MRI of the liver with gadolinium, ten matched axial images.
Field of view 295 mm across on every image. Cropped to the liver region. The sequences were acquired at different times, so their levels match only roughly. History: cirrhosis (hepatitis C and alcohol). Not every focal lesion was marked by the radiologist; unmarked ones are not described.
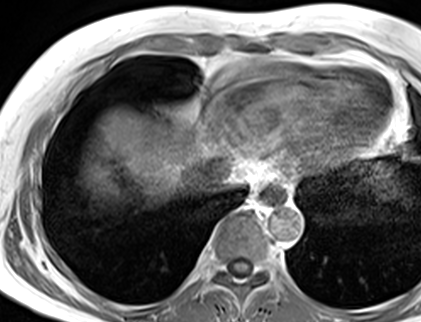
(1/10) T1 in-phase.
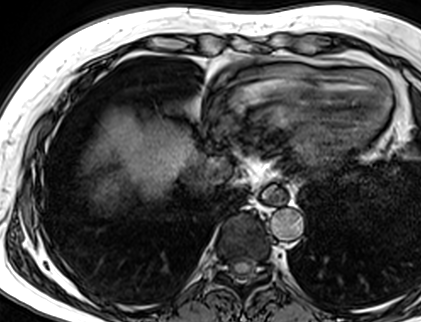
(2/10) T1 out-of-phase.
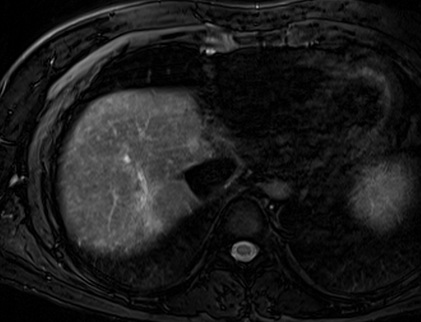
(3/10) T2 with fat suppression. A 12 mm observation in segment 4 has high signal on T2.
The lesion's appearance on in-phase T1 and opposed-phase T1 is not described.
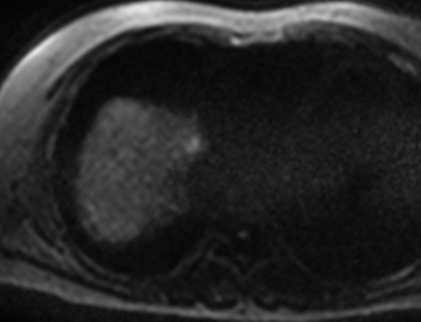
(4/10) DWI at high b-value, b800. The observation is brighter than the liver on high b-value diffusion.
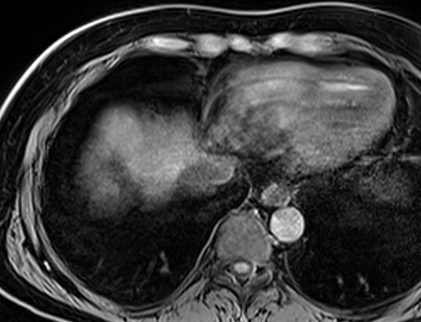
(5/10) Fat-suppressed T1 before contrast. The observation has no correlate on pre-contrast T1.
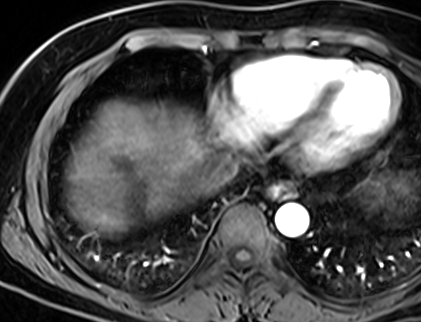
(6/10) Arterial phase, first of three in one breath-hold.
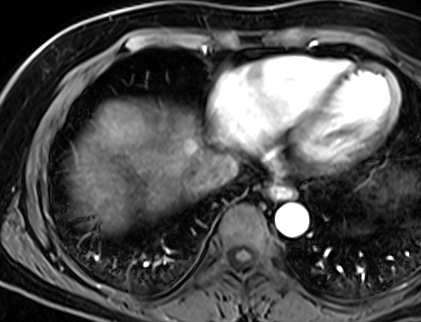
(7/10) Arterial phase, second of three in one breath-hold.
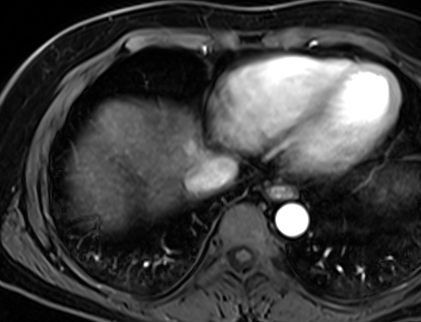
(8/10) Arterial phase, third of three in one breath-hold. The observation enhances more than the liver in the arterial phase.
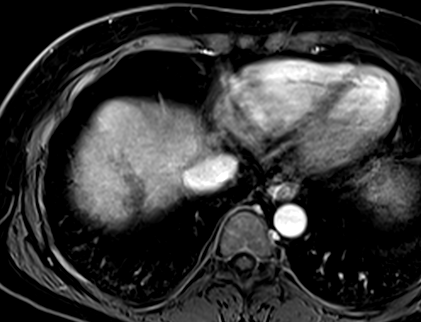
(9/10) Portal venous phase T1 with fat suppression. The observation cannot be told from the liver in the portal venous phase.
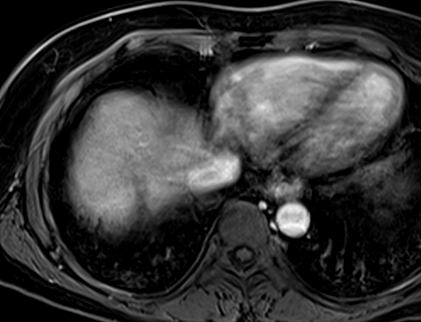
(10/10) Delayed phase T1 with fat suppression. The observation is not visible in the delayed phase.
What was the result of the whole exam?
12 mm observation in segment 4. Major LI-RADS features recorded: arterial phase hyperenhancement. LI-RADS category LR-4 (probably HCC). The major features alone give LR-3; ancillary features allow a step up to LR-4. The radiologist's working diagnosis was a dysplastic nodule.